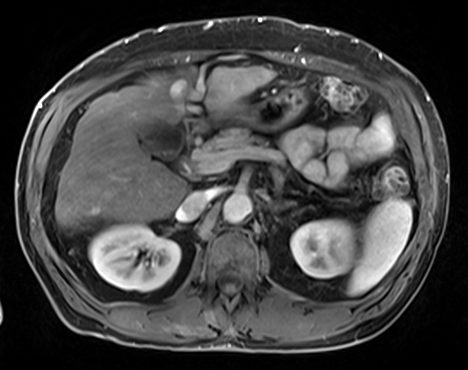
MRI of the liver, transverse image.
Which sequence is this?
Arterial phase T1 with fat suppression.
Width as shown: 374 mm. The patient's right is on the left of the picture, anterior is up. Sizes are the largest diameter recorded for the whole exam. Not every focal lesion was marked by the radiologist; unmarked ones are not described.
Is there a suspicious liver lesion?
An observation of 10 mm in segment 6 is seen. It is brighter than the liver in the arterial phase.
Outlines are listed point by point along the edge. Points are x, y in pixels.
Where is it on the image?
The outline of the observation runs through 93,207 99,208 99,212 95,215 91,215 89,213.
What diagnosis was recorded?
On the whole exam it was read as LI-RADS category LR-2 (probably benign). Recorded as a hemangioma.